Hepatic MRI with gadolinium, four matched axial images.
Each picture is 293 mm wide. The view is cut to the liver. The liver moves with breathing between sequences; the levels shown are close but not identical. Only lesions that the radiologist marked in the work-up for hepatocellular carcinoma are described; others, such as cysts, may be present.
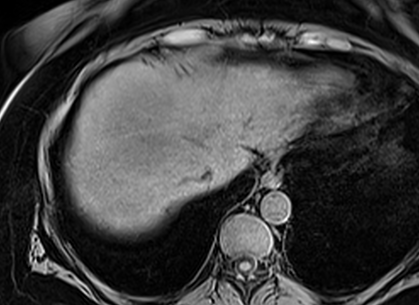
1. Pre-contrast T1 with fat suppression.
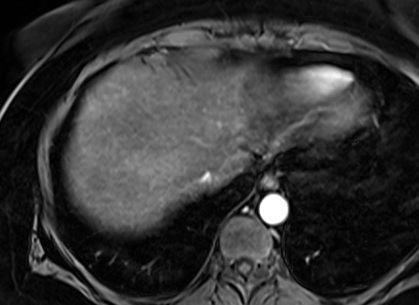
2. T1 fat-sat after contrast, arterial phase.
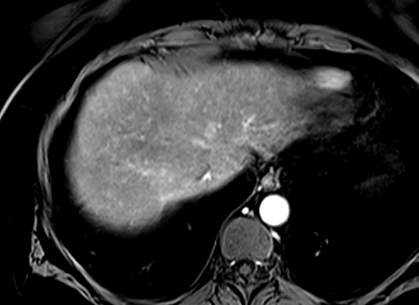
3. Fat-suppressed T1, portal venous phase.
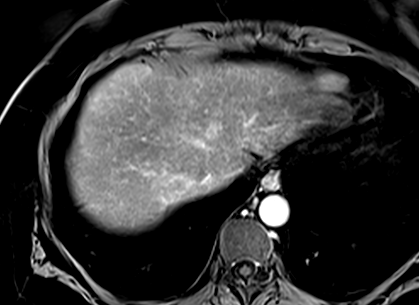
4. T1 fat-sat after contrast, delayed phase.
No hepatocellular carcinoma was diagnosed in this patient. Known cirrhosis.